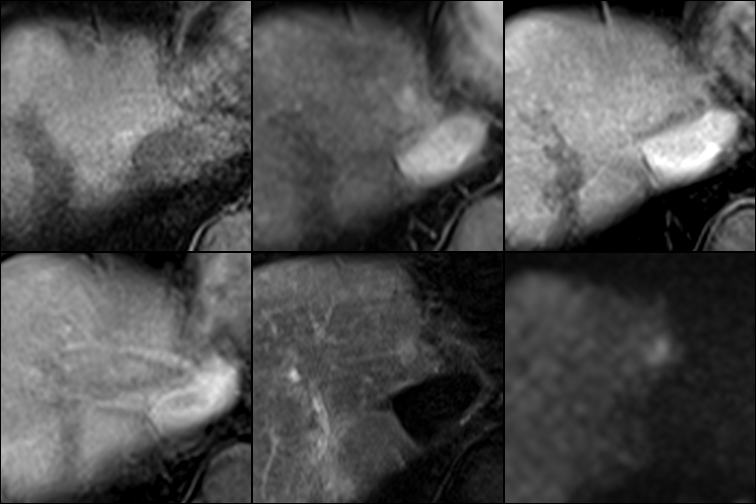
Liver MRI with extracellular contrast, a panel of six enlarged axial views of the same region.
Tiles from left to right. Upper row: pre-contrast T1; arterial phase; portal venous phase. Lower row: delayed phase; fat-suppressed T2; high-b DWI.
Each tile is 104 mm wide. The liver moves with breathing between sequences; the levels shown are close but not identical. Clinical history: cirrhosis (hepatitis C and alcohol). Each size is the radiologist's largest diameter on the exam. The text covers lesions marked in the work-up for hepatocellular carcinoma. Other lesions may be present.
Findings: A 1.2 cm lesion in segment IV is seen. It shows arterial phase hyperenhancement. It is brighter than the liver on T2. It is brighter than the liver on high b-value diffusion. It cannot be told from the liver on pre-contrast T1, in the portal venous phase or in the delayed phase.
Impression: Lesion of 1.2 cm in segment IV. Major features: arterial phase hyperenhancement. LI-RADS category LR-4 (probably HCC). The major features alone give LR-3; ancillary features allow a step up to LR-4. The radiologist's working diagnosis was a dysplastic nodule.